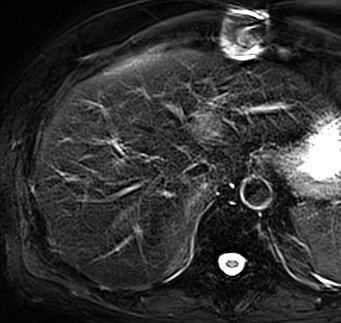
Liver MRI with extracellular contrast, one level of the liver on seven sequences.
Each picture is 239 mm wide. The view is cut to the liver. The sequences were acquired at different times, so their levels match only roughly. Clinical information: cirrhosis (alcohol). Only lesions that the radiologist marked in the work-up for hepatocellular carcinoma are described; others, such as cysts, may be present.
Image 1 of 7: T2 with fat suppression. A nodule in segments II and IV is slightly brighter than the liver on T2.
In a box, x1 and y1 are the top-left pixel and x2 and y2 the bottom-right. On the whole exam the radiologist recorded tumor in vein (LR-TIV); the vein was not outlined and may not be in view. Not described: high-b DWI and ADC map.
Position of the nodule: x1=189 y1=108 x2=228 y2=146.
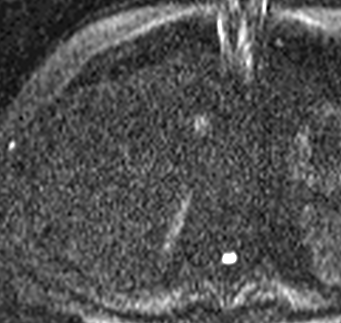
Image 2 of 7: Diffusion-weighted, high b-value (b = 800).
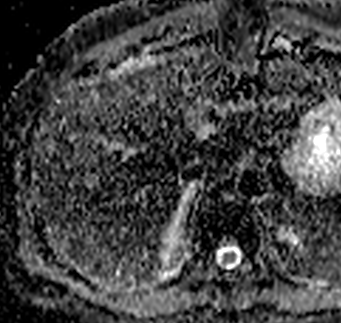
Image 3 of 7: Apparent diffusion coefficient map.
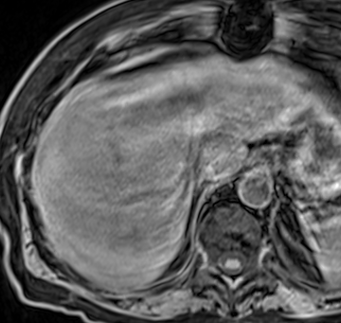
Image 4 of 7: Fat-suppressed T1 before contrast. The nodule is hyperintense on pre-contrast T1. The nodule lies within x1=184 y1=105 x2=228 y2=145.
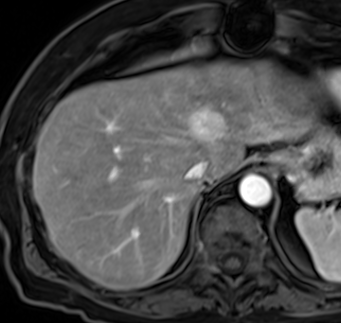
Image 5 of 7: T1 fat-sat after contrast, arterial phase. The nodule shows arterial phase hyperenhancement. Position of the nodule: x1=184 y1=103 x2=228 y2=143.
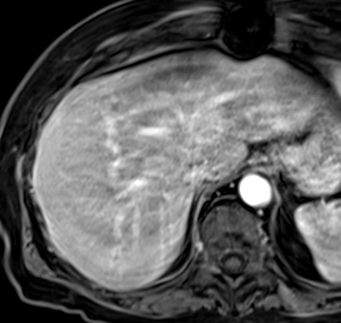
Image 6 of 7: Fat-suppressed T1, portal venous phase. The nodule is brighter than the liver in the portal venous phase. The nodule lies within x1=184 y1=103 x2=228 y2=143.
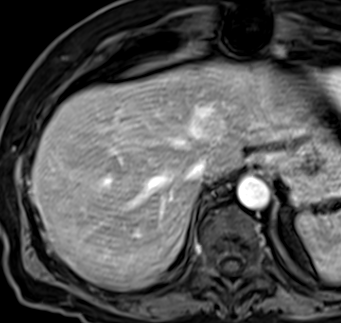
Image 7 of 7: Delayed phase T1 with fat suppression. The nodule is brighter than the liver in the delayed phase. The nodule lies within x1=182 y1=106 x2=226 y2=146.
- Findings: The radiologist also recorded an enhancing capsule. Washout was recorded for this lesion but is not obvious on these images.
- Impression: Nodule in segments II and IV. Biopsy: well differentiated hepatocellular carcinoma.